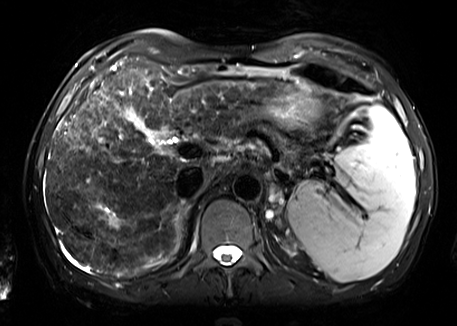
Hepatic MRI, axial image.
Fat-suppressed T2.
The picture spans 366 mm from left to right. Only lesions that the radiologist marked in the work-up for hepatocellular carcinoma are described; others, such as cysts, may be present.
Conclusion: This patient had no HCC. Known cirrhosis.